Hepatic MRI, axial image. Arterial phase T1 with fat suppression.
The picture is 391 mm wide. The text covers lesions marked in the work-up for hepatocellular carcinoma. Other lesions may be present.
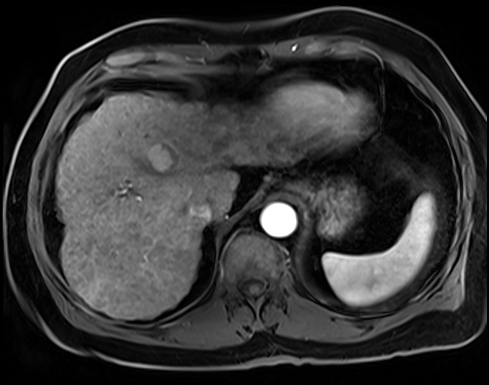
- Findings: A lesion of 31 mm in segment 4 is seen. It shows arterial phase hyperenhancement.
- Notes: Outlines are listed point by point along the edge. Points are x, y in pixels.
- Position: The outline of the lesion runs through 158,142 168,142 179,153 180,163 177,167 166,171 156,170 152,167 148,158 148,151.
- Impression: On the whole exam it was read as LI-RADS LR-5. HCC by imaging criteria.